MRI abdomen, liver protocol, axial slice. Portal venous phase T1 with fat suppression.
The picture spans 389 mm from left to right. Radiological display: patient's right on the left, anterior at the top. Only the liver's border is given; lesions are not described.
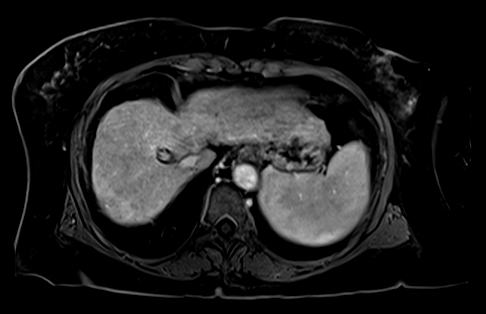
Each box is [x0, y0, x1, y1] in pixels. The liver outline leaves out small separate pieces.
The liver lies within [95, 89, 329, 221].